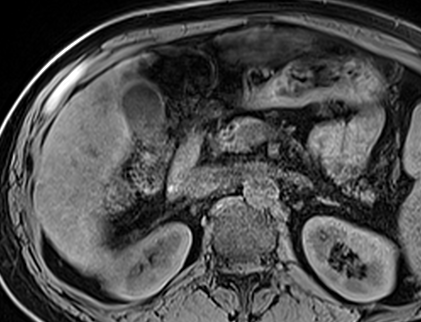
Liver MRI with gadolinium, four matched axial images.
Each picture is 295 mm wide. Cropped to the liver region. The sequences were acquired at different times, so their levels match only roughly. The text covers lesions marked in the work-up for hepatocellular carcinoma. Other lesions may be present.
(1/4) Unenhanced T1 fat-sat. The 12 mm observation in segment 5 has no correlate on pre-contrast T1.
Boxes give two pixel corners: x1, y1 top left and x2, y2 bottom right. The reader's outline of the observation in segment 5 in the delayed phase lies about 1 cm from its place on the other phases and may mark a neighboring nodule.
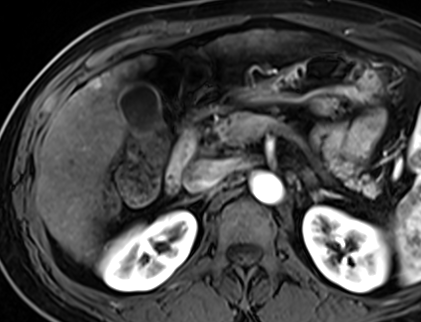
(2/4) Arterial phase T1 with fat suppression. The observation shows arterial phase hyperenhancement. The observation lies within x1=91 y1=78 x2=101 y2=88.
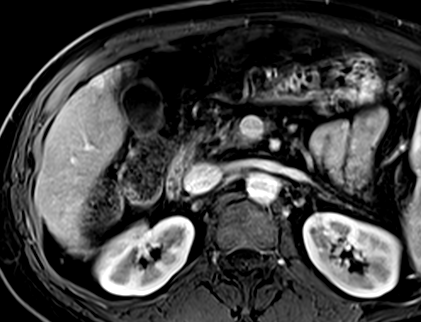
(3/4) Portal venous phase T1 with fat suppression. The observation is brighter than the liver in the portal venous phase and has no enhancing capsule. Bounding box of the observation: x1=90 y1=75 x2=103 y2=89.
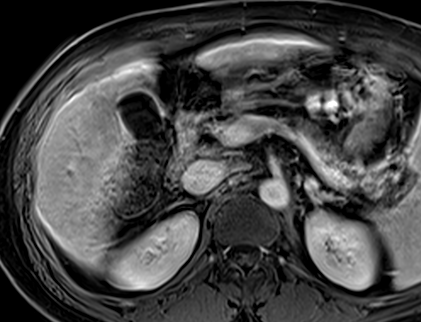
(4/4) Delayed phase T1 with fat suppression. The observation is about isointense to the liver in the delayed phase. Position of the observation: x1=87 y1=86 x2=97 y2=95.
Description: Washout in the portal venous phase was recorded for this lesion but is not obvious on these images.
Conclusion: 12 mm observation in segment 5. LR-5 (definitely HCC). HCC by imaging criteria.